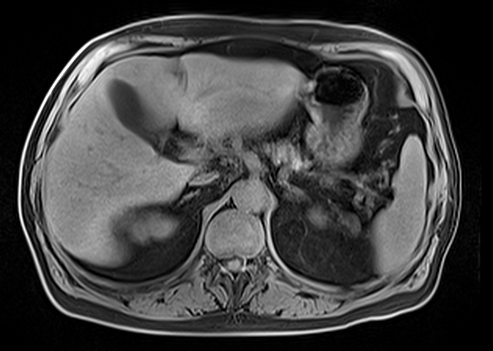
Liver MRI, transverse image.
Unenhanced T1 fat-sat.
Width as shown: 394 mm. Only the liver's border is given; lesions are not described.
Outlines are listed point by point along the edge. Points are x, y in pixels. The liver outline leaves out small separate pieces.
The outline of the liver runs through (186, 54) (210, 55) (227, 61) (277, 63) (290, 66) (299, 77) (298, 98) (276, 124) (259, 135) (239, 142) (214, 144) (199, 134) (185, 131) (178, 125) (170, 128) (157, 123) (146, 115) (131, 89) (125, 85) (117, 86) (112, 91) (112, 102) (121, 121) (129, 130) (144, 144) (159, 152) (163, 157) (180, 163) (194, 163) (198, 168) (184, 183) (184, 188) (160, 207) (136, 209) (123, 216) (120, 221) (123, 251) (118, 259) (107, 264) (85, 262) (76, 254) (72, 254) (61, 243) (55, 235) (46, 214) (46, 195) (44, 193) (46, 171) (52, 149) (58, 142) (66, 118) (86, 90) (116, 60) (121, 58) (179, 57).